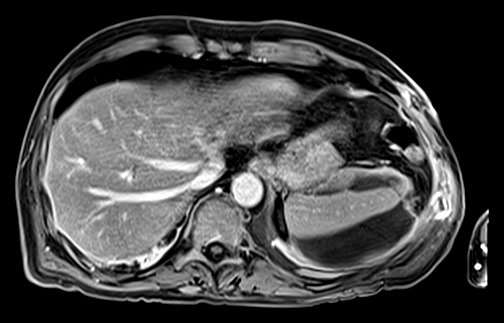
MRI of the liver, transverse image.
T1 fat-sat after contrast, delayed phase.
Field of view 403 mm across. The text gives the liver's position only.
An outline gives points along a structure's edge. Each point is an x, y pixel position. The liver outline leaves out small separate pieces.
The liver's border passes through (125, 81) (163, 81) (187, 85) (195, 89) (202, 90) (213, 97) (222, 100) (235, 110) (227, 119) (219, 134) (219, 139) (217, 141) (219, 156) (214, 169) (206, 184) (190, 201) (189, 209) (182, 222) (171, 233) (168, 233) (152, 246) (134, 256) (126, 259) (102, 259) (76, 248) (57, 229) (49, 216) (49, 211) (45, 202) (45, 157) (47, 155) (47, 147) (52, 132) (57, 127) (63, 113) (75, 101) (101, 85) (108, 84) (110, 82).